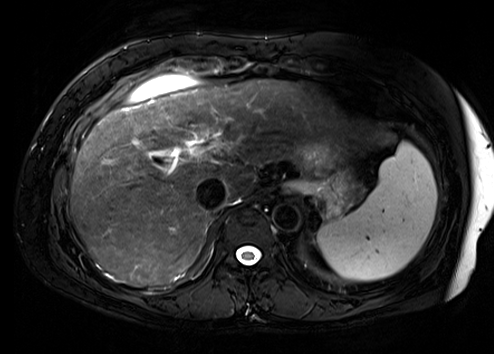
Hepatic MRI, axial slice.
T2 fat-sat.
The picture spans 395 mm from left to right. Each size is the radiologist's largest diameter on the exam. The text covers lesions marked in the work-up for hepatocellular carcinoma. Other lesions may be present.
FINDINGS: A nodule of 9 mm in segment VIII is seen. It is slightly brighter than the liver on T2. A 37 mm segment II mass is seen. It has high signal on T2.
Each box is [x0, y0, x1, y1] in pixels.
Bounding box of the nodule in segment VIII: [133, 125, 141, 134]. Position of the mass in segment II: [301, 144, 332, 169].
Impression: Whole exam. The nodule in segment VIII: LR-4, presumed dysplastic nodule. The mass in segment II: LR-5, HCC by imaging.